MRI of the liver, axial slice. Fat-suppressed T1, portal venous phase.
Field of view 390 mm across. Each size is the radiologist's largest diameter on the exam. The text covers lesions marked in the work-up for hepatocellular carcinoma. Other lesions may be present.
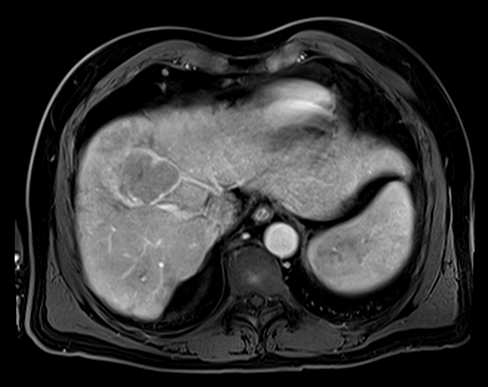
Description: A 70 mm segment VIII lesion is seen. It is darker than the liver in the portal venous phase (washout) and is bordered by an enhancing capsule.
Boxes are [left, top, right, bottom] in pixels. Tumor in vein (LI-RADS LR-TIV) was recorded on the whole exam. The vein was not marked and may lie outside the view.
Position of the lesion: [105, 150, 178, 205].